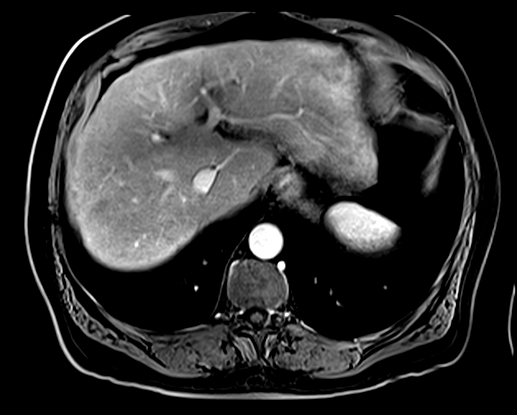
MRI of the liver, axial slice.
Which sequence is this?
Portal venous phase T1 with fat suppression.
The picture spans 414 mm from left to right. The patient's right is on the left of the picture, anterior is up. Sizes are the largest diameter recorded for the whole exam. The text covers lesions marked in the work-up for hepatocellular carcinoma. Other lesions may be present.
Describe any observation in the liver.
A 28 mm segment 7 lesion is seen. It shows subtle washout in the portal venous phase and has no enhancing capsule. It is cut away from its widest part here.
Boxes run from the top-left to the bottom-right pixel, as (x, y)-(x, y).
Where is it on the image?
Bounding box of the lesion: (158, 210)-(174, 229).
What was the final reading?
Reading of the full exam: LR-5, definitely HCC. Biopsy: well differentiated hepatocellular carcinoma.